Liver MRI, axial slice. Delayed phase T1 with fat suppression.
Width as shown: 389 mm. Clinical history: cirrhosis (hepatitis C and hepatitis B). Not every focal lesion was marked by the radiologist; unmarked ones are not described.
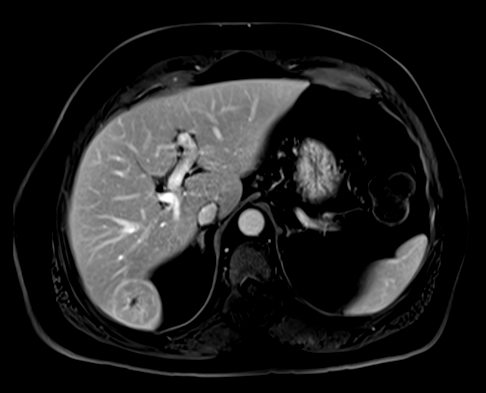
Description: There is a lesion of 50 mm in segments 6 and 7. It shows no washout in the delayed phase and has an enhancing capsule.
Summary: With all sequences, the radiologist's category is LI-RADS category LR-5 (definitely HCC). HCC by imaging criteria.